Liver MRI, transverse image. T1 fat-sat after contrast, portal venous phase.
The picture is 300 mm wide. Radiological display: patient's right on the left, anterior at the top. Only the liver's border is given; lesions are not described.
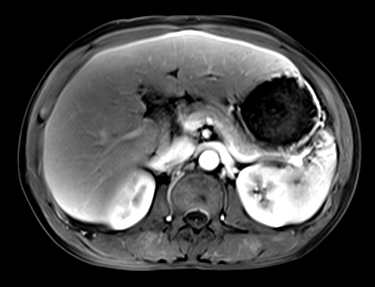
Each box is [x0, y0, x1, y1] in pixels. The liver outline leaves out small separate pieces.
The liver lies within [43, 31, 299, 221].